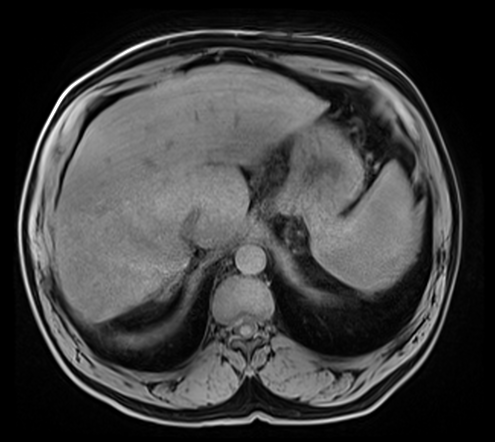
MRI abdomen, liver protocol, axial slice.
Unenhanced T1 fat-sat.
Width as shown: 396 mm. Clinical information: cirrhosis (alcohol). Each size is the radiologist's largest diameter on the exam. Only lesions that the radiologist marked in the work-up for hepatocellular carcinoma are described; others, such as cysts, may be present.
Conclusion: No hepatocellular carcinoma was diagnosed in this patient.